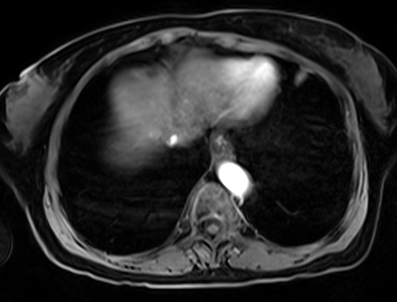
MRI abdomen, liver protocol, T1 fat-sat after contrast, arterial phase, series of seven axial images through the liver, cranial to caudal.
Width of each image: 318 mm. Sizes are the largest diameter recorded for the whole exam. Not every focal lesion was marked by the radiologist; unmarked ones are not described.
(1/7)
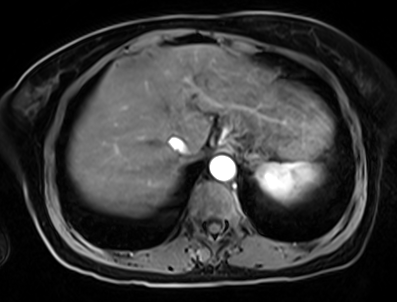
(2/7)
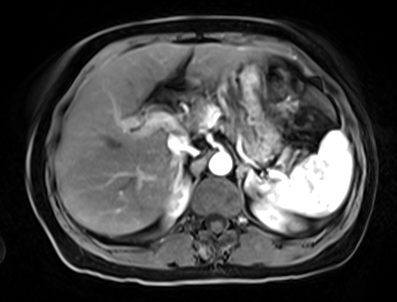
(3/7) A 14 mm segment VI lesion is about isointense to the liver in the arterial phase.
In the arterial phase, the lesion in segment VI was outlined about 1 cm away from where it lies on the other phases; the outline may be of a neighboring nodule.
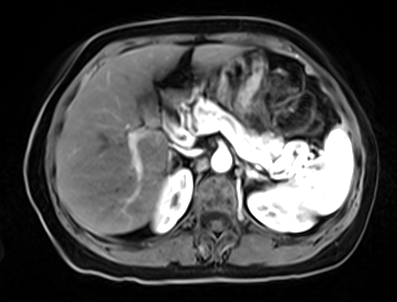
(4/7)
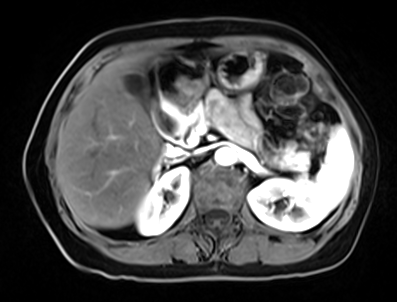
(5/7)
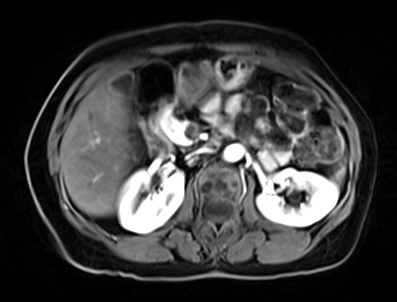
(6/7)
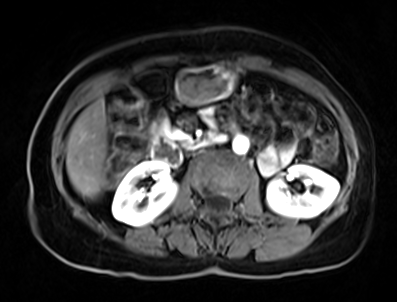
(7/7)
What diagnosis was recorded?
One lesion marked on this exam: lesion of 14 mm in segment VI, LR-M, biopsy-proven HCC. Recorded pattern: single tumor; Barcelona criteria: very early stage. The liver is cirrhotic. Background liver as recorded for the exam: no cirrhotic distortion.